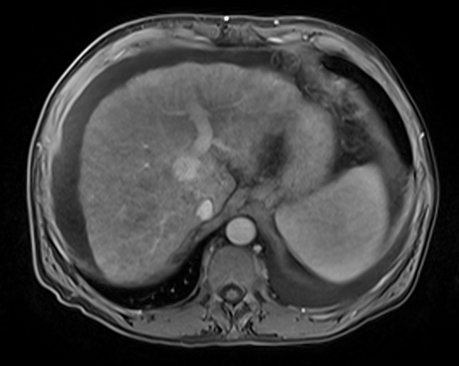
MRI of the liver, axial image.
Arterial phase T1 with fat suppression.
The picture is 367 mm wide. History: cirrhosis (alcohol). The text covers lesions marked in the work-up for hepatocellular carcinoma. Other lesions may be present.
{"findings": "A 2.4 cm segment 8 nodule is seen. It is brighter than the liver in the arterial phase.",
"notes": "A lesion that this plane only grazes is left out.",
"impression": "Reading of the full exam: LI-RADS LR-5. Biopsy showed hepatocellular carcinoma."}